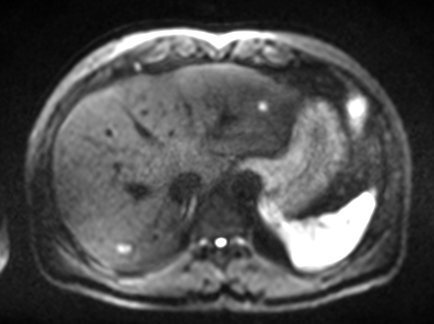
Liver MRI, axial slice.
Diffusion-weighted, high b-value, b800.
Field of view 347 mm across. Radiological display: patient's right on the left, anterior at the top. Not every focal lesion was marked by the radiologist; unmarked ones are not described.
No HCC was found on this exam. No cirrhosis was recorded.